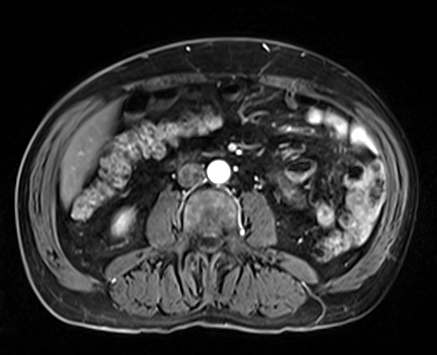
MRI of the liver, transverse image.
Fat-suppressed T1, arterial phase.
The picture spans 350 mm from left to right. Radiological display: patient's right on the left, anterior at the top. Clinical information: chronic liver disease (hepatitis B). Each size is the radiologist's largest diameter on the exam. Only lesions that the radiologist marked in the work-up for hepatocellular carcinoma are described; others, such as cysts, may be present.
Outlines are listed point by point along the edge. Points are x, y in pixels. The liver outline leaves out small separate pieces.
Liver outline: 115,103 115,115 111,122 110,129 98,149 96,160 88,170 81,189 66,207 63,201 62,191 64,160 67,150 89,120.